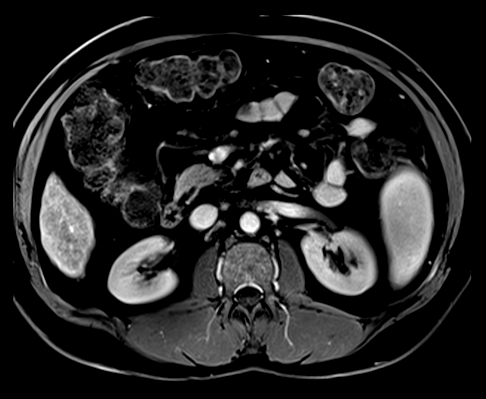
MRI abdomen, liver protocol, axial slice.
Delayed phase T1 with fat suppression.
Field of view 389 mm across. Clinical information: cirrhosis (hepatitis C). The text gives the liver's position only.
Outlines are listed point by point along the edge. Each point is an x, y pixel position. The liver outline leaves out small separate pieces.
The liver's border passes through (53, 177) (61, 183) (68, 194) (92, 218) (91, 237) (86, 248) (85, 259) (83, 261) (81, 272) (72, 272) (54, 256) (38, 227) (38, 217) (43, 206) (43, 191).